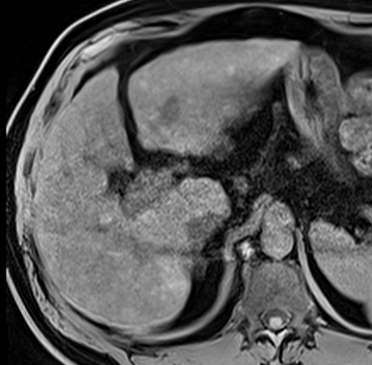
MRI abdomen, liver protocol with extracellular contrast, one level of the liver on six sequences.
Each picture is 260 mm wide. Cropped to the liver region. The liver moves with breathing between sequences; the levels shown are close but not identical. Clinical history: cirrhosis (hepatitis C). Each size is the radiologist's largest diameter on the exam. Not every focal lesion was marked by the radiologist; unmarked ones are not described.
Image 1: Pre-contrast T1 with fat suppression. The 29 mm segment 7 lesion is not visible on pre-contrast T1.
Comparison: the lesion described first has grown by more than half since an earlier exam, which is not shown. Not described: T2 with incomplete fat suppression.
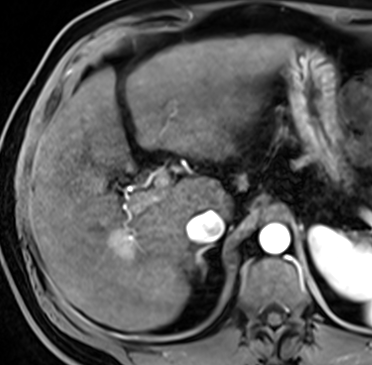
Image 2: Fat-suppressed T1, arterial phase. The lesion shows arterial phase hyperenhancement.
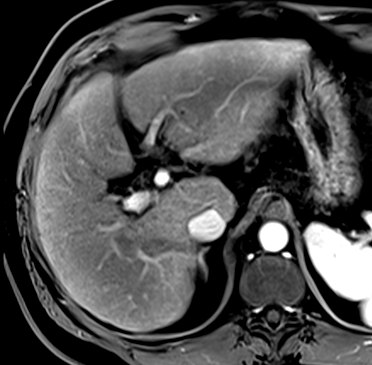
Image 3: Portal venous phase T1 with fat suppression. The lesion washes out in the portal venous phase and has an enhancing capsule.
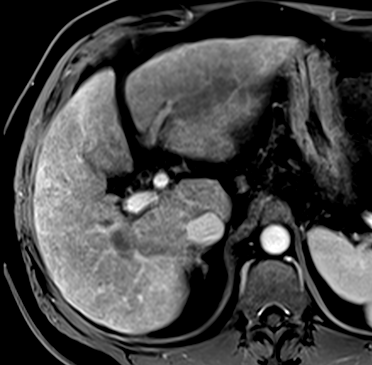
Image 4: T1 fat-sat after contrast, delayed phase. The lesion is darker than the liver in the delayed phase (washout).
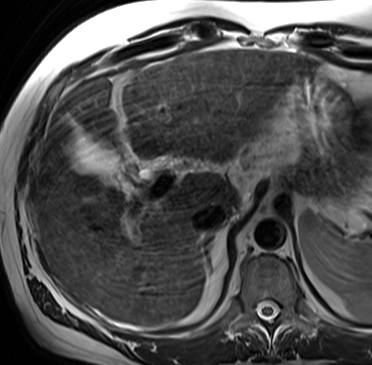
Image 5: T2 with incomplete fat suppression.
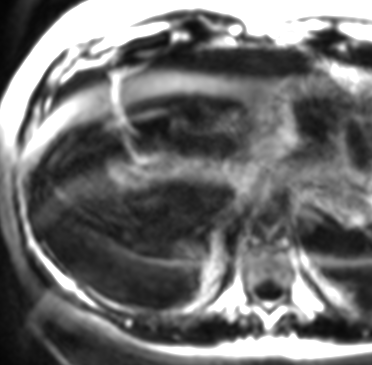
Image 6: DWI at high b-value (b = 600). The lesion has no correlate on high b-value diffusion.
LI-RADS category LR-5 (definitely HCC). HCC by imaging criteria.